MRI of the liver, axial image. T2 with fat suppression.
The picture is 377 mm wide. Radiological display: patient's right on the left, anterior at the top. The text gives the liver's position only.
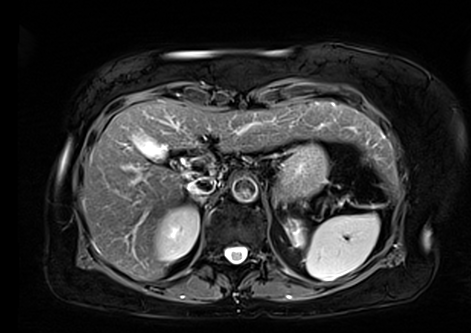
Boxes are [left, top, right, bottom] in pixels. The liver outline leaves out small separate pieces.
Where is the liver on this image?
Bounding box of the liver: [86, 102, 398, 277].